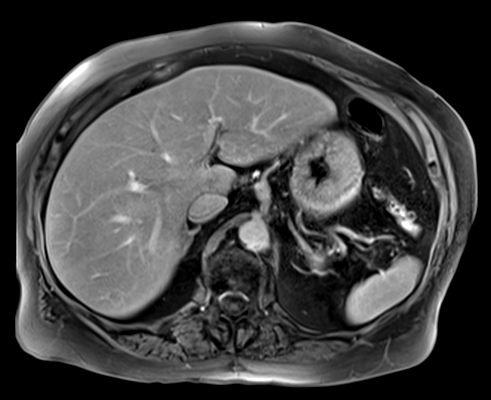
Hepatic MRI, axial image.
T1 fat-sat after contrast, delayed phase.
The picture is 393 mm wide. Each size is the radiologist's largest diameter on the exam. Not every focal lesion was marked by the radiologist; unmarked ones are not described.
Reading: There is a 16 mm segment VII lesion. It is about isointense to the liver in the delayed phase and has an enhancing capsule. Washout in the delayed phase was recorded for this lesion and is subtle at most on this image.
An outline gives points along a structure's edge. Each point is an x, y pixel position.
Outline of the lesion: 111,291 119,291 122,294 121,302 118,305 111,300.